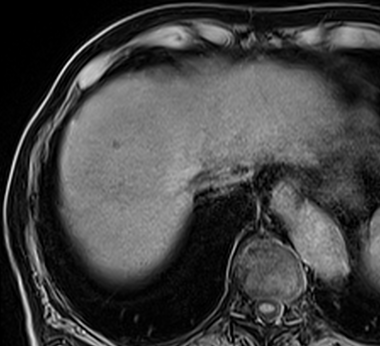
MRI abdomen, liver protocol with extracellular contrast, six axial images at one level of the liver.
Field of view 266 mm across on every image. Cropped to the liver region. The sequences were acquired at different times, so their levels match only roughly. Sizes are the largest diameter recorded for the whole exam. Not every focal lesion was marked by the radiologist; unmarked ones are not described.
1. Unenhanced T1 fat-sat.
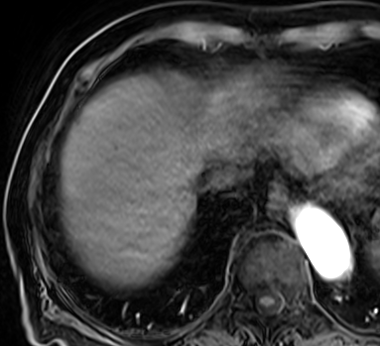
2. First of three arterial acquisitions.
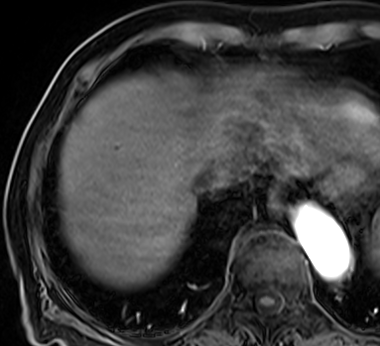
3. Arterial phase, second of three in one breath-hold.
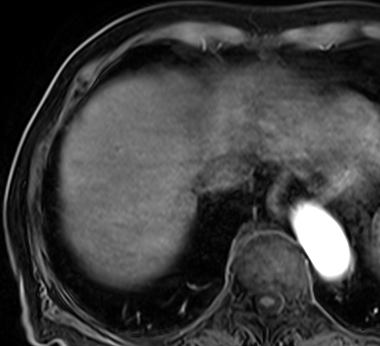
4. Third of three arterial acquisitions.
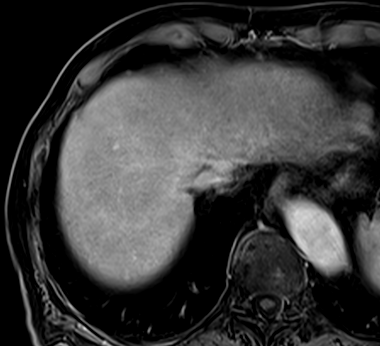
5. T1 fat-sat after contrast, portal venous phase.
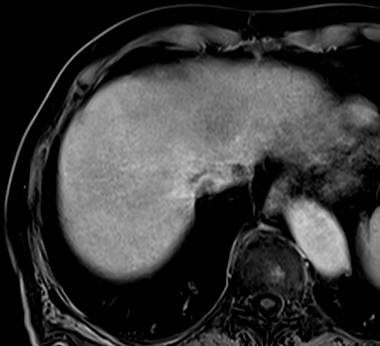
6. Fat-suppressed T1, delayed phase.
No HCC was found on this exam. Background: cirrhosis.